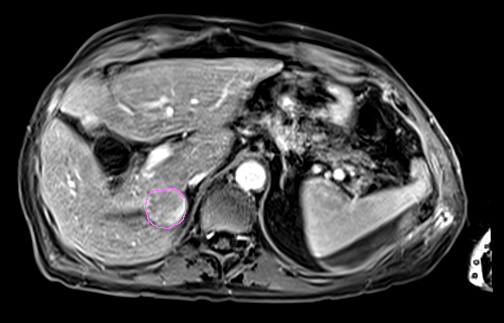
MRI of the liver, transverse image.
T1 fat-sat after contrast, portal venous phase.
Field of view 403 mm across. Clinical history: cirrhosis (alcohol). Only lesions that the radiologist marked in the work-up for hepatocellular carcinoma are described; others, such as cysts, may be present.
{"findings": "This image shows a mass of 3.5 cm in segment 7. It shows subtle washout in the portal venous phase and has an enhancing capsule.",
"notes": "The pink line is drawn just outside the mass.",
"impression": "With all sequences, the radiologist's category is LR-5, definitely HCC. Biopsy: well differentiated hepatocellular carcinoma."}